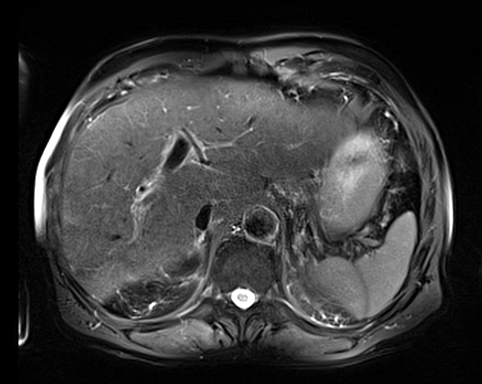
MRI abdomen, liver protocol, axial image.
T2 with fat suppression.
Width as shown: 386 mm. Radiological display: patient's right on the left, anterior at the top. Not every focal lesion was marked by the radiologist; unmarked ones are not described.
{"impression": "No hepatocellular carcinoma was diagnosed in this patient. Background: cirrhosis."}